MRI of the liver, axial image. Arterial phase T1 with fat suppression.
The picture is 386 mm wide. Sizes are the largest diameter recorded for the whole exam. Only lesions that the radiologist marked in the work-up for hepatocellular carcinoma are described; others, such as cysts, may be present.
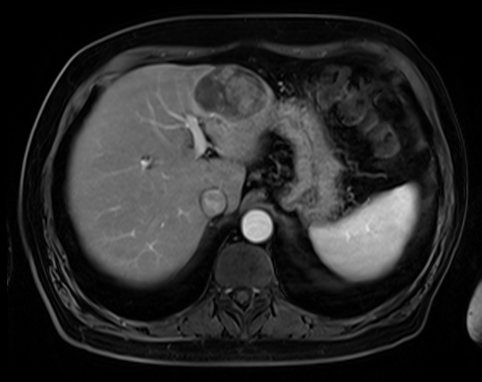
- Findings: This image shows a lesion of 6.2 cm in segments II and III. It is darker than the liver in the arterial phase. The radiologist also recorded arterial phase hyperenhancement, which is hard to see on this image.
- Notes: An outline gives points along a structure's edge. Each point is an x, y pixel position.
- Position: Outline of the lesion: 222,65 239,66 265,82 267,98 263,109 245,119 230,121 222,116 210,114 201,108 195,98 196,85 208,71.
- Impression: With all sequences, the radiologist's category is LI-RADS category LR-5 (definitely HCC). Diagnosed as hepatocellular carcinoma on imaging.